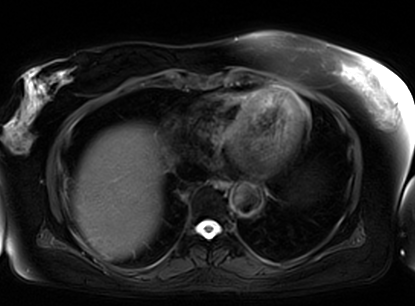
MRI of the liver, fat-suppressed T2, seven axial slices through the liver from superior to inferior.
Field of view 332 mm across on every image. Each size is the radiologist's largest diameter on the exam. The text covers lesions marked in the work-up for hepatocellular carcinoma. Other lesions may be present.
Image 1 of 7
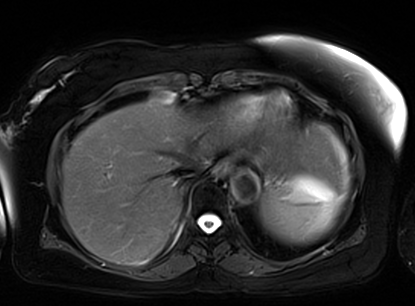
Image 2 of 7
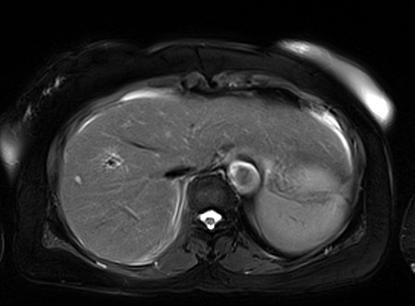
Image 3 of 7
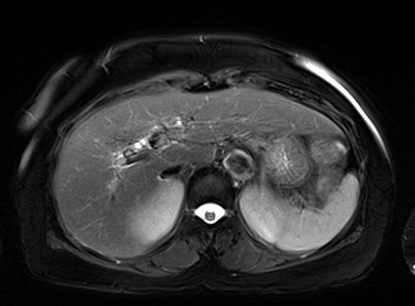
Image 4 of 7
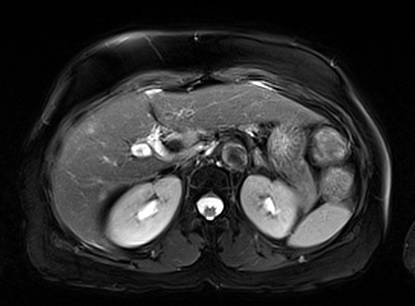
Image 5 of 7
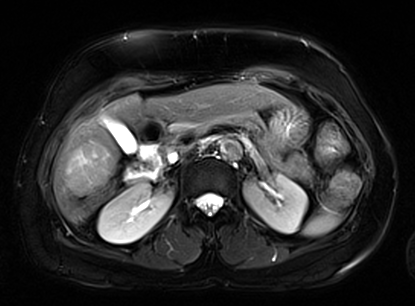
Image 6 of 7: A 47 mm segment 5 observation is hyperintense on T2.
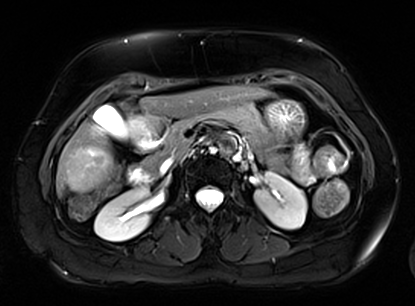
Image 7 of 7: The observation is seen again.
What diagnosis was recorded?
Marked on the whole exam (one): 47 mm observation in segment 5, LR-5, biopsy-proven HCC. Single tumor, early stage by the Barcelona criteria. Background: cirrhosis. Background liver as recorded for the exam: mild cirrhotic distortion.